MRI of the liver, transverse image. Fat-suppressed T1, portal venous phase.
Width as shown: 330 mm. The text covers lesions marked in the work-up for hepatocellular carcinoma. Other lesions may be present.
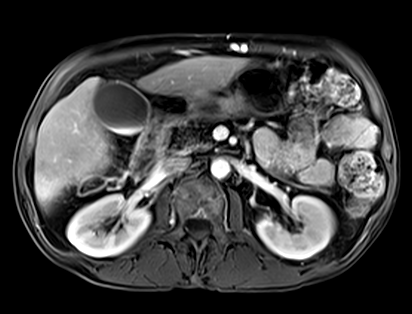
FINDINGS: A 15 mm segment 5 observation is seen. It does not wash out in the portal venous phase and has no enhancing capsule. This slice passes off its center.
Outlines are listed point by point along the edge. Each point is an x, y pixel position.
Outline of the observation: 102,143 106,145 107,150 104,153 98,153 99,145.